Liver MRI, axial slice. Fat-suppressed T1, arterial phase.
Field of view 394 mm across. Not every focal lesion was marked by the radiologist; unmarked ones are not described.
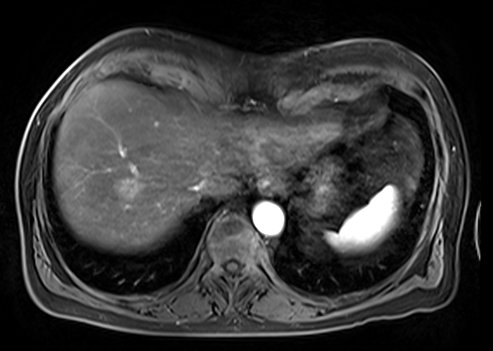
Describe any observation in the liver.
30 mm lesion in segment VII. It enhances more than the liver in the arterial phase. This slice passes off its center.
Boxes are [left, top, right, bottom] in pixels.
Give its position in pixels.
The lesion lies within [118, 182, 141, 198].